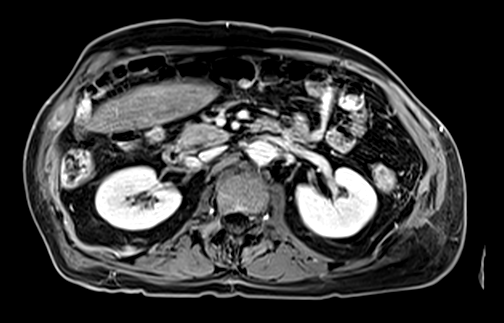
MRI abdomen, liver protocol, transverse image.
T1 fat-sat after contrast, delayed phase.
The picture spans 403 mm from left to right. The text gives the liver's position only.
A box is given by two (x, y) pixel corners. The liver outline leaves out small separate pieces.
Bounding box of the liver: (89, 82)-(216, 131).